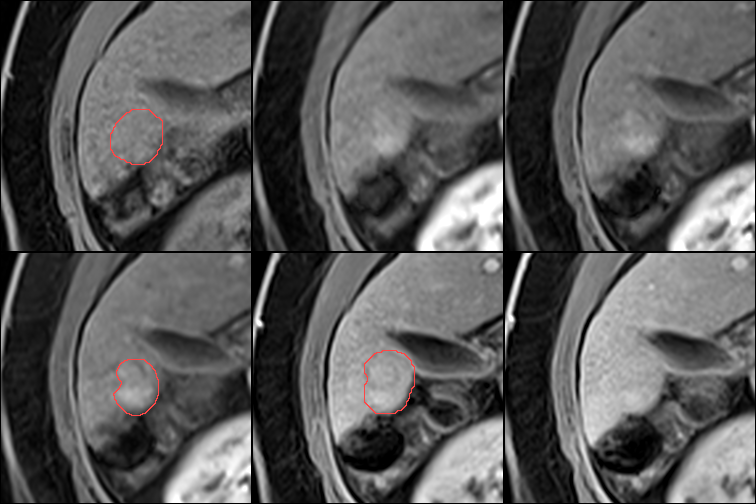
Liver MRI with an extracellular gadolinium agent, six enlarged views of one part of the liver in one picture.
Tiles from left to right. Upper row: pre-contrast T1; arterial phase, first of three in one breath-hold; arterial phase, second of three in one breath-hold. Lower row: arterial phase, third of three in one breath-hold; portal venous phase; delayed phase.
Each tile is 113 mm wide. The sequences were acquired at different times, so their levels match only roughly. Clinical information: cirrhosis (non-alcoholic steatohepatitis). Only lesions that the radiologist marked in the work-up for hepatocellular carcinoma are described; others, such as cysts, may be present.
This image shows a 3.0 cm segment V lesion. It has nearly the same signal as the liver on pre-contrast T1. It shows arterial phase hyperenhancement. It shows no washout in the portal venous phase.
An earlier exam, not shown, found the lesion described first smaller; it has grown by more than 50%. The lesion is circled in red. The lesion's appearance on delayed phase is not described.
LR-5 (definitely HCC). Biopsy showed well differentiated hepatocellular carcinoma.